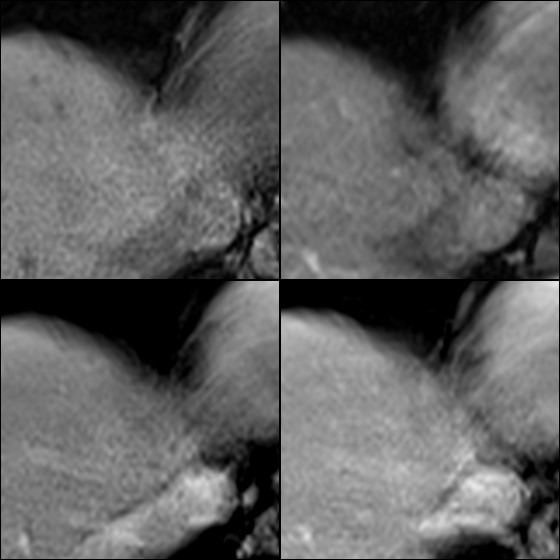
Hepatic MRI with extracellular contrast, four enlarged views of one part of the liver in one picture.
Top row, left to right: pre-contrast T1; arterial phase. Bottom row: portal venous phase; delayed phase.
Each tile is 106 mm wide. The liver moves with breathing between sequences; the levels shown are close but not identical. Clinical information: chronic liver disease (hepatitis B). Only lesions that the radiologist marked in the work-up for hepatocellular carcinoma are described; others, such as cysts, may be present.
No HCC was found on this exam.